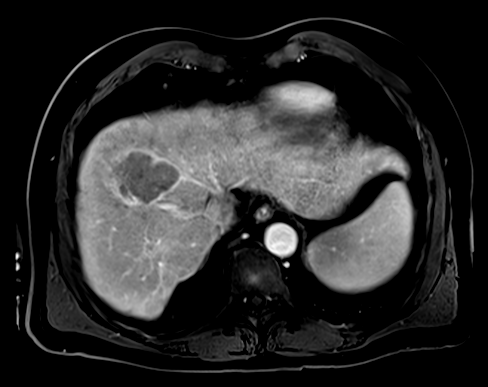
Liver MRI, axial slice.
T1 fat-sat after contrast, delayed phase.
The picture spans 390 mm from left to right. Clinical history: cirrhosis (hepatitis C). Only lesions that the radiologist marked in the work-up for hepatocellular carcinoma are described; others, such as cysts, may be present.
{"findings": "This image shows a 70 mm segment 8 observation. It is darker than the liver in the delayed phase (washout) and is bordered by an enhancing capsule.",
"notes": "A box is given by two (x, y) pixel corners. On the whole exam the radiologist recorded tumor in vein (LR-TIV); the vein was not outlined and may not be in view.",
"position": "Bounding box of the observation: (107, 150)-(180, 205).", "impression": "Recorded as hepatocellular carcinoma."}